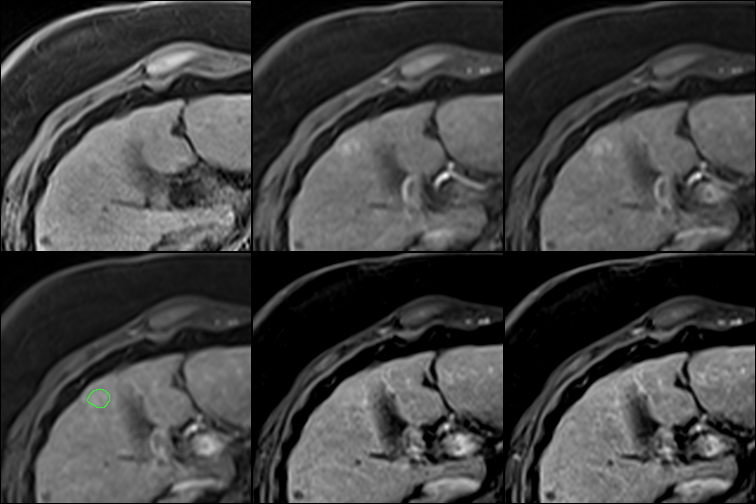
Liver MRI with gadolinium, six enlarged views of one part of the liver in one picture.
Top row, left to right: pre-contrast T1; arterial phase, first of three in one breath-hold; second of three arterial acquisitions. Bottom row: third of three arterial acquisitions; portal venous phase; delayed phase.
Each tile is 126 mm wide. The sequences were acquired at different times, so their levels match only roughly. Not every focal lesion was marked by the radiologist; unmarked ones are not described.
This image shows a 13 mm lesion in segment 5. It enhances more than the liver in the arterial phase. It cannot be told from the liver on pre-contrast T1, in the portal venous phase or in the delayed phase. These views pass off its widest part.
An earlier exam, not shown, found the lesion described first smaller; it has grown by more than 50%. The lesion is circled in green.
Major LI-RADS features recorded: arterial phase hyperenhancement and threshold growth. LI-RADS LR-4. The major features alone would give LR-5; the radiologist chose one step lower. Biopsy: well differentiated hepatocellular carcinoma.